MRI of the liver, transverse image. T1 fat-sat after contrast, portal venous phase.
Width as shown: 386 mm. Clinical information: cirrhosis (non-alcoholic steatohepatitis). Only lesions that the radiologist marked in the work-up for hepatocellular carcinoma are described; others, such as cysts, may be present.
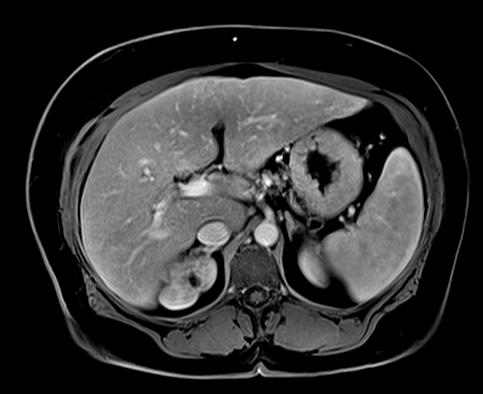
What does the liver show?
No HCC was found on this exam.